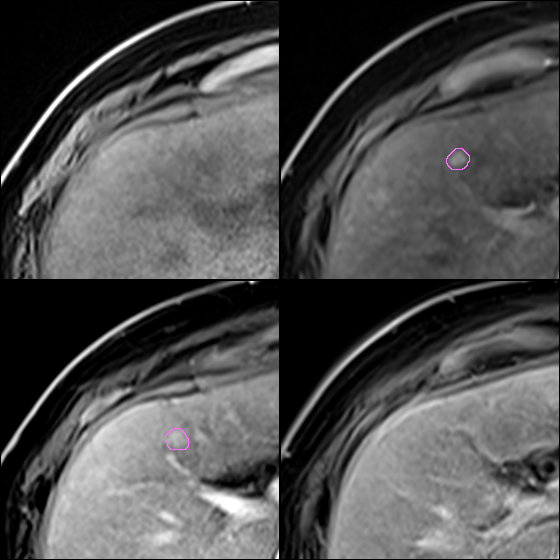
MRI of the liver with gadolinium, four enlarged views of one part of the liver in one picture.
Tiles from left to right. Upper row: pre-contrast T1; arterial phase. Lower row: portal venous phase; delayed phase.
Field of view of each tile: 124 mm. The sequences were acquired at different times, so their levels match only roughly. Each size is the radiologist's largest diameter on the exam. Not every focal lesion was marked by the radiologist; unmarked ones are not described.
Description: There is an observation of 9 mm in segment VIII. It shows arterial phase hyperenhancement. It stays brighter than the liver in the portal venous phase (no washout) and shows no capsule. It has no correlate on pre-contrast T1 or in the delayed phase.
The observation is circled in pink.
Impression: Observation of 9 mm in segment VIII. Major LI-RADS features recorded: arterial phase hyperenhancement. LI-RADS category LR-4 (probably HCC). The major features alone give LR-3; ancillary features allow a step up to LR-4. Recorded as a presumed dysplastic nodule; not diagnosed as HCC.